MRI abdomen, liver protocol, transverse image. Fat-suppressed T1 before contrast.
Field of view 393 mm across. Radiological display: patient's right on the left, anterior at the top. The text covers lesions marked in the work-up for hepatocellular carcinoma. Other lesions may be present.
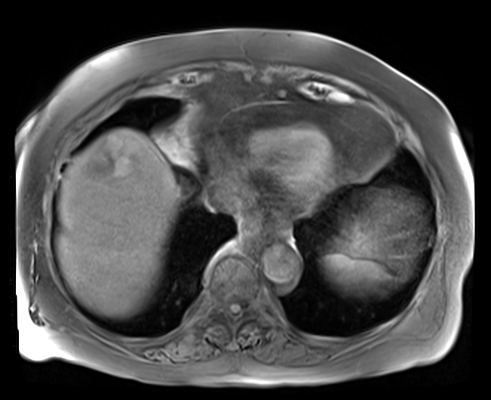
- Findings: A 57 mm segment 8 mass is seen. It is about isointense to the liver on pre-contrast T1.
- Impression: With all sequences, the radiologist's category is LR-5 (definitely HCC). Diagnosed as hepatocellular carcinoma on imaging.